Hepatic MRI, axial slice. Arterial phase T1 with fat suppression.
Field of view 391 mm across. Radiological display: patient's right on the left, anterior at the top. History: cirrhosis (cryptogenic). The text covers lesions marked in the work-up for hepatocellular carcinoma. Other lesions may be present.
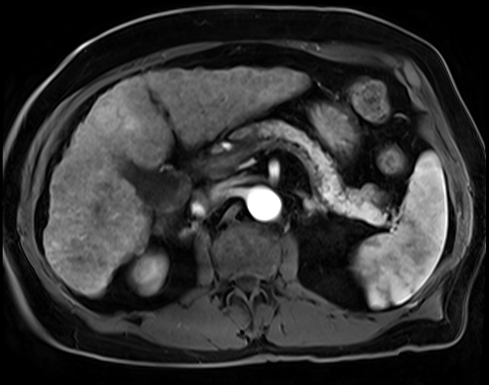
An observation of 45 mm in segment 4 is seen. It is hyperenhancing in the arterial phase.
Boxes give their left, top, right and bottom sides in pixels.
The observation lies within left=96, top=107, right=135, bottom=130. Reading of the full exam: LI-RADS LR-5. Diagnosed as hepatocellular carcinoma on imaging.